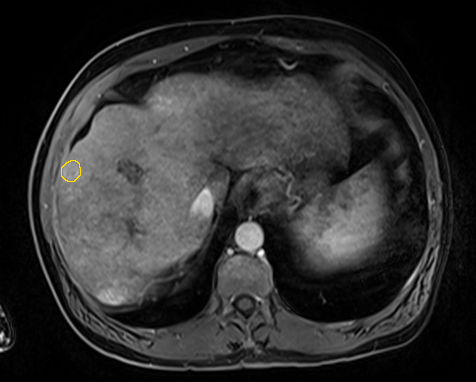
MRI of the liver, axial image.
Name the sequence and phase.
Fat-suppressed T1, arterial phase.
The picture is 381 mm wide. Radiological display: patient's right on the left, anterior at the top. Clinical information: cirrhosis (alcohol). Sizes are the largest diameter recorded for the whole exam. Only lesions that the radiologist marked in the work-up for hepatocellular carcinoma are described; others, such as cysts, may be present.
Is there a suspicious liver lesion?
This image shows a 15 mm lesion in segment VIII. It is hyperintense in the arterial phase.
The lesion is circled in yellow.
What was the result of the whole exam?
Reading of the full exam: LR-5 (definitely HCC). Diagnosed as hepatocellular carcinoma on imaging.